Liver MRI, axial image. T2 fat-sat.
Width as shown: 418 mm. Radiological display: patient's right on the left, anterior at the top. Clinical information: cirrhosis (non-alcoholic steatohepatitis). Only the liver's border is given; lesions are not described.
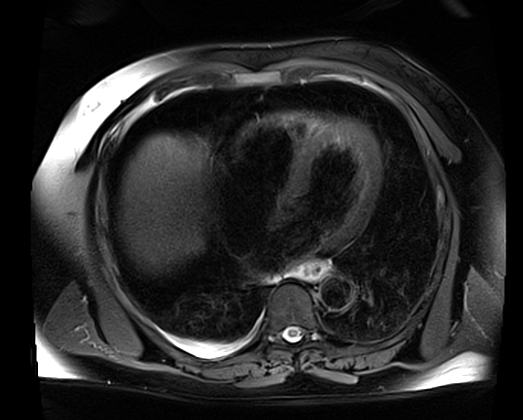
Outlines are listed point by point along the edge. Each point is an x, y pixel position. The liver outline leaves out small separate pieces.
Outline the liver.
Liver outline: 168,139 189,140 193,142 196,150 196,186 191,200 191,227 196,239 191,246 166,263 145,264 125,250 121,228 122,199 128,182 144,152 155,141.